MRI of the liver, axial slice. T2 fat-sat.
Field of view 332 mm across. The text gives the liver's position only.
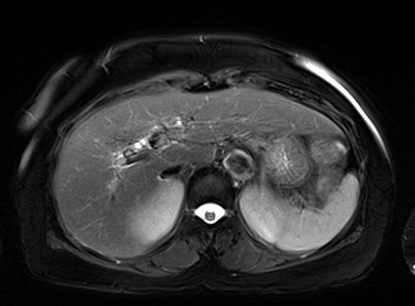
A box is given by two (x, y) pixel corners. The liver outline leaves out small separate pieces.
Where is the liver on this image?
The liver lies within (56, 91)-(337, 254).